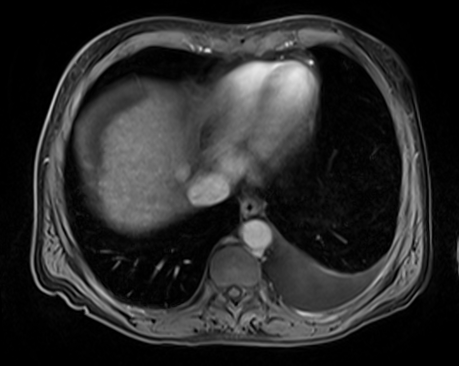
Hepatic MRI, axial slice.
Arterial phase T1 with fat suppression.
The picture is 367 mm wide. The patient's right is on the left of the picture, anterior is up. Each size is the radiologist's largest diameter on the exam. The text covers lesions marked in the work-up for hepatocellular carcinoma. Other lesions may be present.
Findings: 16 mm observation in segment 8. It is hyperintense in the arterial phase.
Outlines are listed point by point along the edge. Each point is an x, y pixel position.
The outline of the observation runs through (182, 164) (188, 165) (189, 172) (186, 178) (181, 182) (176, 178) (176, 171).